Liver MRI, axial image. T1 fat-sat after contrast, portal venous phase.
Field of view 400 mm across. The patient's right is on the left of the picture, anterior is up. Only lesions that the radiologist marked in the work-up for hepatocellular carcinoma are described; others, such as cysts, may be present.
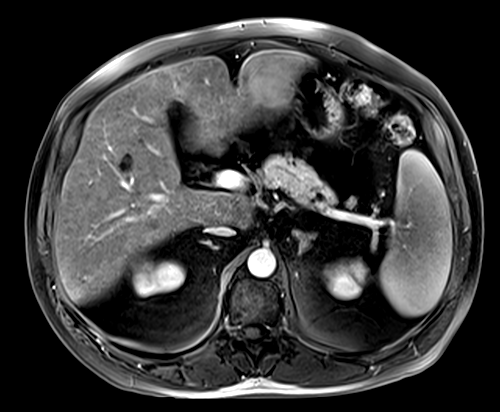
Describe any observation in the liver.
There is a 42 mm segment III mass. It has nearly the same signal as the liver in the portal venous phase. The radiologist also recorded an enhancing capsule in the portal venous phase. Washout in the portal venous phase was recorded for this lesion and is subtle at most on this image.